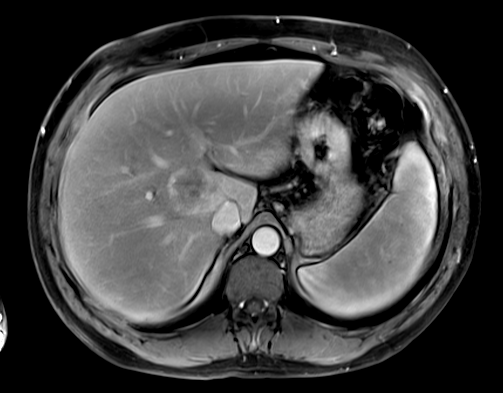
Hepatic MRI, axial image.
T1 fat-sat after contrast, portal venous phase.
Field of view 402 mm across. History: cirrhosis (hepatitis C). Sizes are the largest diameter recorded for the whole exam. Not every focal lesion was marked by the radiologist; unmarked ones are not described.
A 7.0 cm mass in segment 1 is seen. It is darker than the liver in the portal venous phase (washout) and is bordered by an enhancing capsule. This slice passes off its center.
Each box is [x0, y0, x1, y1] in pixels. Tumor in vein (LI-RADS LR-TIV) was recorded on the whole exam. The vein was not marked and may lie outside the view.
Bounding box of the mass: [168, 170, 223, 214]. Recorded as hepatocellular carcinoma.